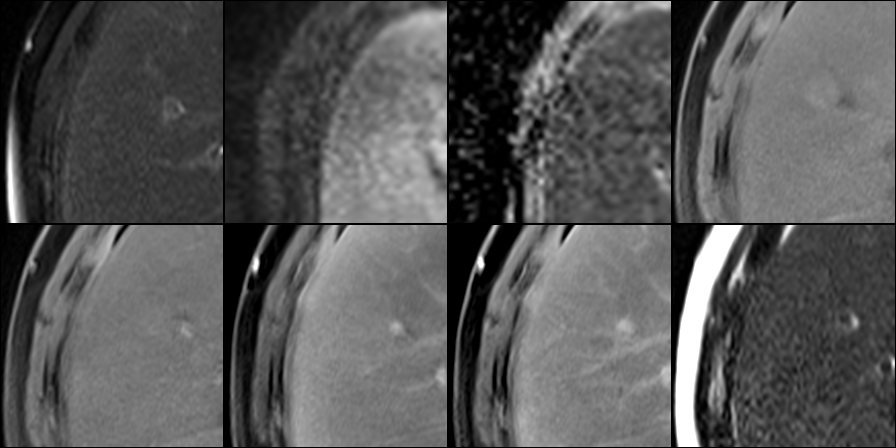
Liver MRI with gadolinium, a panel of eight enlarged axial views of the same region.
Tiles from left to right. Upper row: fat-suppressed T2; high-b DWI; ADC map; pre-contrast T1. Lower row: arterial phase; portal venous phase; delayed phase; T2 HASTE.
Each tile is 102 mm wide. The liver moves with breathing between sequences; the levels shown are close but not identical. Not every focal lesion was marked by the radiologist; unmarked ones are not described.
A 22 mm segment VIII lesion is seen. It is slightly brighter than the liver on pre-contrast T1. It is not visible on T2, on high b-value diffusion, on the ADC map, in the arterial phase, in the portal venous phase or in the delayed phase. No restricted diffusion is seen.
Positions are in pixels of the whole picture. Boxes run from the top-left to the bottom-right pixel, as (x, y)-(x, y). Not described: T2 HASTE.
Position of the lesion on the pre-contrast T1 tile: (807, 72)-(841, 110). LI-RADS LR-3. Biopsy showed a dysplastic nodule.